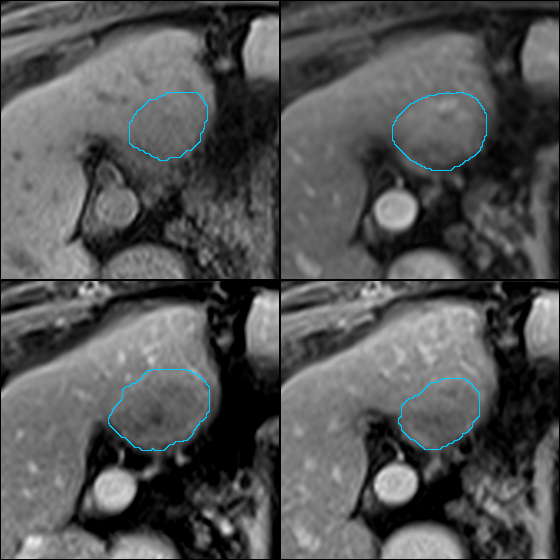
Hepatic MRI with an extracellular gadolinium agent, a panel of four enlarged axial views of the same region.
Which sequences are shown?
Tiles from left to right. Upper row: pre-contrast T1; arterial phase. Lower row: portal venous phase; delayed phase.
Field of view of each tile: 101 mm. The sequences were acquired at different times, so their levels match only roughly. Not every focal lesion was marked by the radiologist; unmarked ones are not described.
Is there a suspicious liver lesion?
There is a mass of 44 mm in segment 4. It is darker than the liver on pre-contrast T1. It has nearly the same signal as the liver in the arterial phase. It shows washout in the portal venous phase. It washes out in the delayed phase. An enhancing capsule was recorded for this lesion. Arterial phase hyperenhancement was recorded for this lesion but is not obvious on these views. These views pass off its widest part.
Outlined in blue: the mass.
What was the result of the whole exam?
44 mm mass in segment 4. Also recorded: fat in the lesion. LI-RADS category LR-5 (definitely HCC). HCC by imaging criteria.